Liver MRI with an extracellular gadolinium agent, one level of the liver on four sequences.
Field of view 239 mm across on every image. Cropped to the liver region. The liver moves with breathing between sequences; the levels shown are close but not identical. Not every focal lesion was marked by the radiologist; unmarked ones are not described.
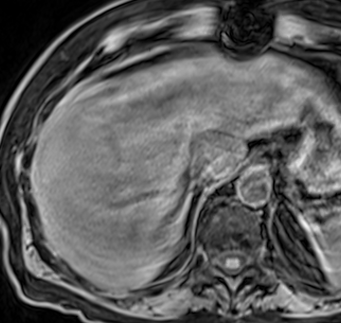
1. Fat-suppressed T1 before contrast. An observation in segments II and IV is mildly hyperintense on pre-contrast T1.
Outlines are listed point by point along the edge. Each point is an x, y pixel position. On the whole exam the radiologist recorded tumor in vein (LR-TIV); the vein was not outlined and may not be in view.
Outline of the observation: 211,101 217,103 216,112 226,124 231,126 229,134 219,146 212,146 202,151 183,137 183,129 181,128 179,120 190,111.
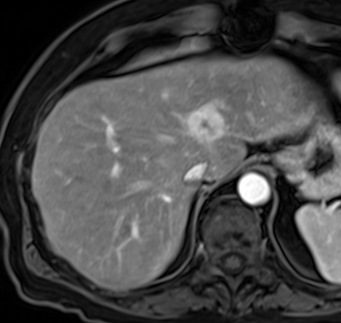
2. Fat-suppressed T1, arterial phase. The observation is hyperenhancing in the arterial phase. Outline of the observation: 212,99 217,101 216,111 225,122 230,124 230,129 228,135 219,145 212,145 202,150 183,136 183,128 179,118 189,110.
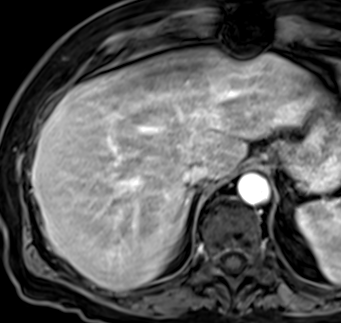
3. Portal venous phase T1 with fat suppression. The observation is brighter than the liver in the portal venous phase. The outline of the observation runs through 212,99 217,101 216,111 225,122 230,124 230,129 228,135 219,145 212,145 202,150 183,136 183,128 179,118 189,110.
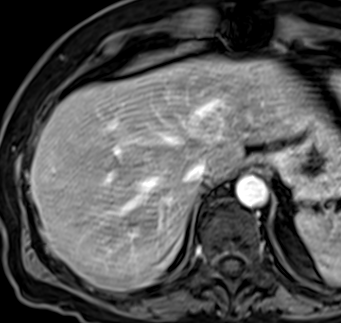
4. Delayed phase T1 with fat suppression. The observation is brighter than the liver in the delayed phase. The outline of the observation runs through 210,100 219,100 230,113 232,120 228,125 229,130 226,138 218,147 204,150 201,153 182,139 182,131 178,121.
- Findings: The radiologist also recorded an enhancing capsule. Washout was recorded for this lesion but is not obvious on these images.
- Impression: Observation in segments II and IV. Tissue diagnosis: well differentiated HCC.